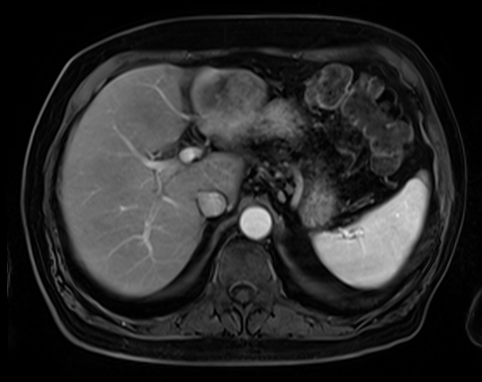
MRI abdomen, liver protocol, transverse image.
Fat-suppressed T1, arterial phase.
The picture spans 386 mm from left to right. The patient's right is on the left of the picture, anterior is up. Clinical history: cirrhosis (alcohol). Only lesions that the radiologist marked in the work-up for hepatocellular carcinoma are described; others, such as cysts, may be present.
- Findings: 6.2 cm mass in segments 2 and 3. It is darker than the liver in the arterial phase. Arterial phase hyperenhancement was recorded for this lesion but is not obvious on this image.
- Impression: On the whole exam it was read as LI-RADS LR-5. HCC by imaging criteria.